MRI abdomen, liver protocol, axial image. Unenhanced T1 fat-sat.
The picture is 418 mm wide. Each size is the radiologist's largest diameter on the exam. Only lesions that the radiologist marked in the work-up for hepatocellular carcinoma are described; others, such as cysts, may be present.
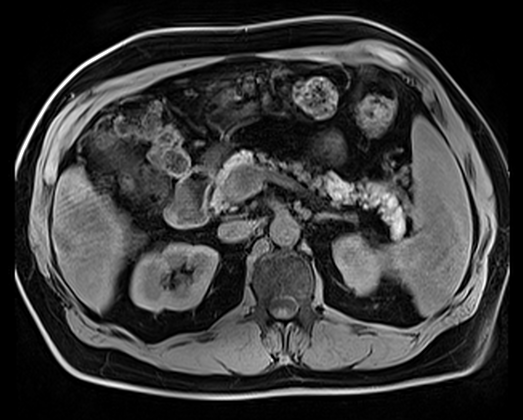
FINDINGS: This image shows an 18 mm segment 5 nodule. It can be seen on pre-contrast T1.
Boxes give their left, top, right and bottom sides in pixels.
Bounding box of the nodule: left=68, top=186, right=84, bottom=203.